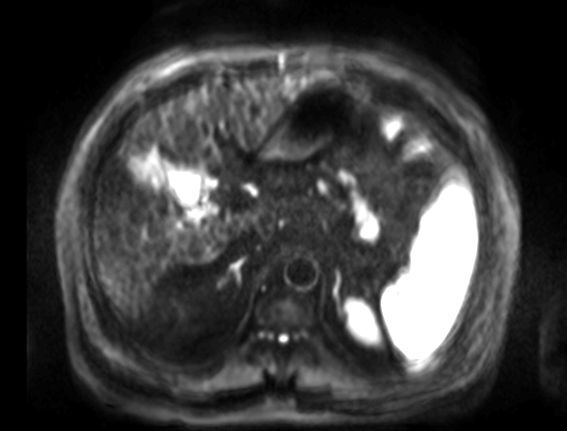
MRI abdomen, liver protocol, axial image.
DWI at high b-value, b600.
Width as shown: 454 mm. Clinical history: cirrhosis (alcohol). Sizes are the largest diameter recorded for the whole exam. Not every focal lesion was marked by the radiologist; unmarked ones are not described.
Findings: A 48 mm segment V mass is seen. It is much brighter than the liver on high b-value diffusion.
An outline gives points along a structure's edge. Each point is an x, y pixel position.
The outline of the mass runs through 154,146 158,147 161,167 165,177 165,184 161,189 154,189 145,182 136,178 131,173 129,168 129,160 136,153 145,153.
Conclusion: With all sequences, the radiologist's category is LI-RADS category LR-5 (definitely HCC). Biopsy: well differentiated hepatocellular carcinoma.